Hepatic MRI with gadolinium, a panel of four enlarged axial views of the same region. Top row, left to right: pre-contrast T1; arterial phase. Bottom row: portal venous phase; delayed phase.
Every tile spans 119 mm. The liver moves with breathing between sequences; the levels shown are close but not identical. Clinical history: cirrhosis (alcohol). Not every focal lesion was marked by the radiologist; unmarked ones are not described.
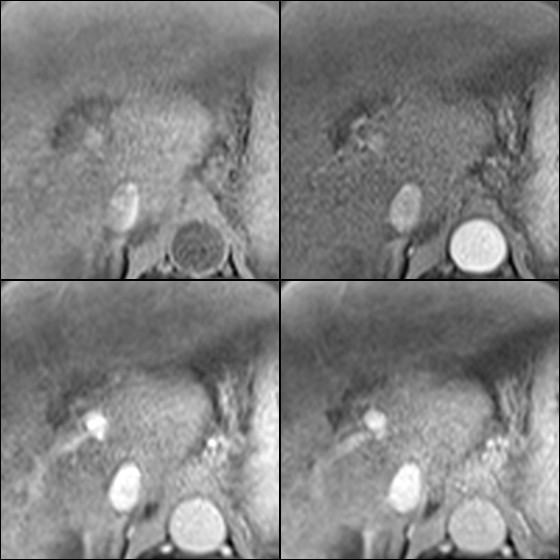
This patient had no HCC.